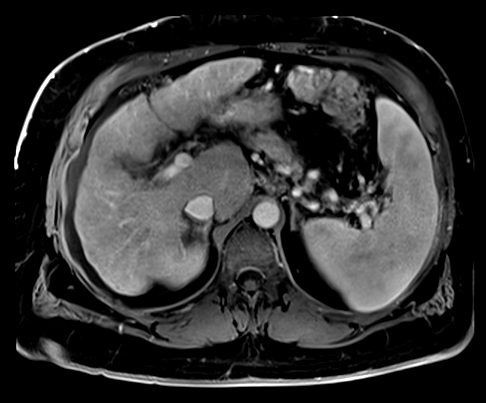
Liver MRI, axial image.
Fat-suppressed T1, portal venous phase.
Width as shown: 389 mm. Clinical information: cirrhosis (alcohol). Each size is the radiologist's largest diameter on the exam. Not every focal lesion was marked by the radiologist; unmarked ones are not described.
Impression: This patient had no HCC.